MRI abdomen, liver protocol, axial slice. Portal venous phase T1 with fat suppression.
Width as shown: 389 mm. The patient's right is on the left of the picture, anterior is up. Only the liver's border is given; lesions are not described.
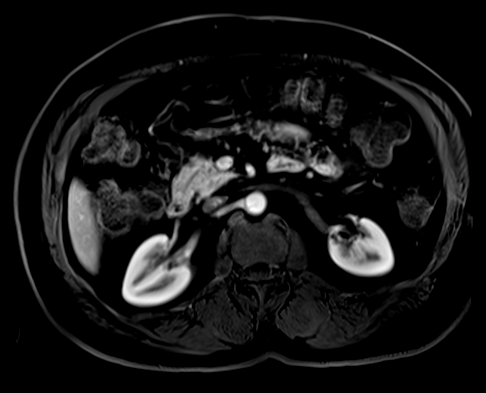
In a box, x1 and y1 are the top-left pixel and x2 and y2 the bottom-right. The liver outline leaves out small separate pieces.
Bounding box of the liver: x1=66 y1=181 x2=98 y2=272.